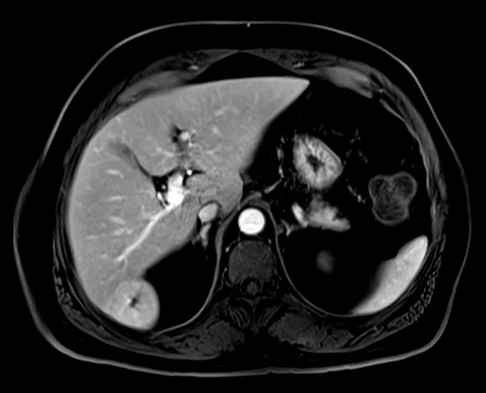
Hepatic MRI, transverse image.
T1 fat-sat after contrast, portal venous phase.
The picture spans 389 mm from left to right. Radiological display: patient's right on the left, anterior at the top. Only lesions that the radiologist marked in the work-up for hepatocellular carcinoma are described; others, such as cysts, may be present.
Findings: There is a 50 mm lesion in segments VI and VII. It stays brighter than the liver in the portal venous phase (no washout). The radiologist also recorded an enhancing capsule in the portal venous phase.
IMPRESSION: On the whole exam it was read as LR-5, definitely HCC. Diagnosed as hepatocellular carcinoma on imaging.